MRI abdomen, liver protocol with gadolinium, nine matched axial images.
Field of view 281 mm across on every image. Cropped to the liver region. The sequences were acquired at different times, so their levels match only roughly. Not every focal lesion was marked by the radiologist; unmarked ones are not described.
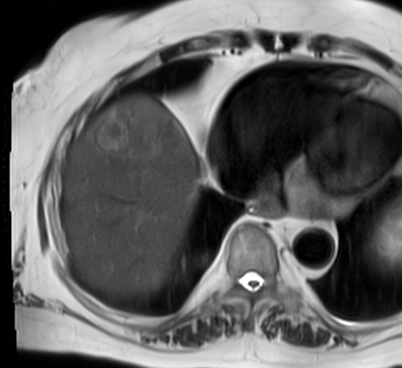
Image 1: Single-shot T2 without fat suppression.
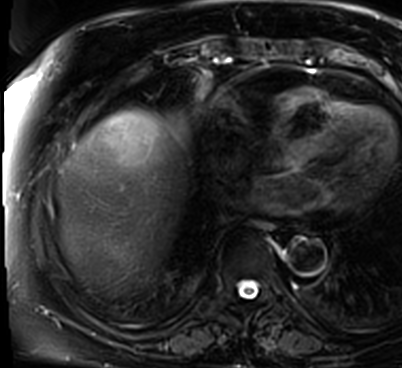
Image 2: T2 fat-sat. An observation of 57 mm in segment 8 is brighter than the liver on T2.
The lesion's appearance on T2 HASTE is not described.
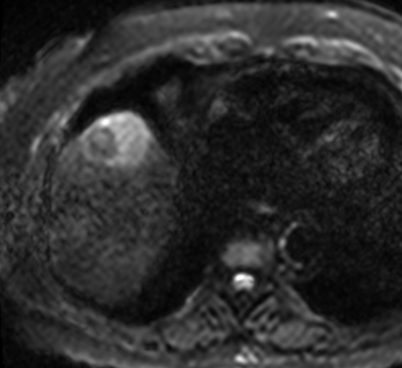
Image 3: DWI at low b-value (b = 50 s/mm²).
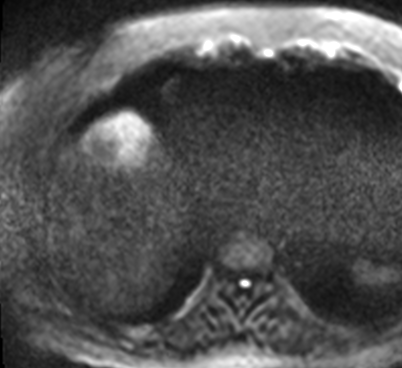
Image 4: Diffusion-weighted, high b-value, b800. The observation is brighter than the liver on high b-value diffusion.
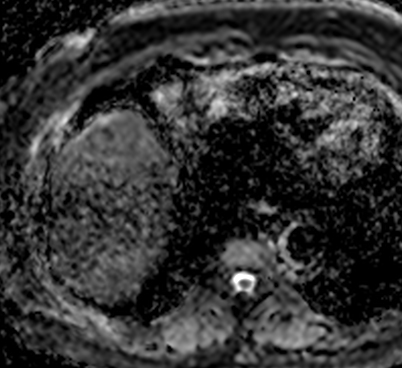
Image 5: Apparent diffusion coefficient map. The observation is visible on the ADC map.
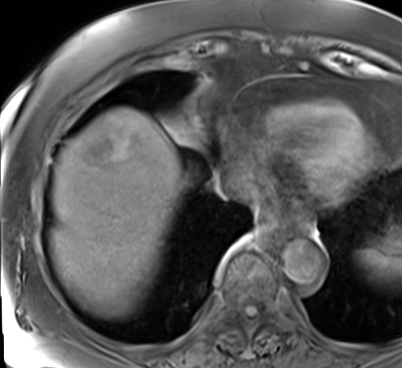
Image 6: Fat-suppressed T1 before contrast. The observation is about isointense to the liver on pre-contrast T1.
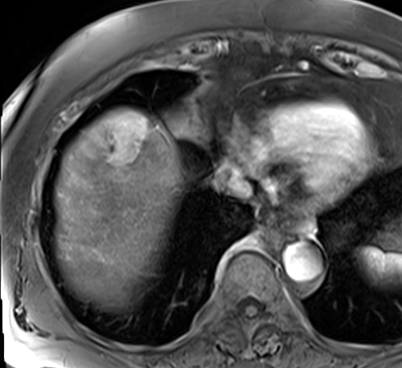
Image 7: T1 fat-sat after contrast, arterial phase. The observation enhances more than the liver in the arterial phase.
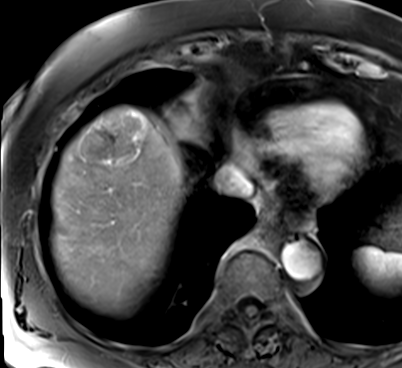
Image 8: Portal venous phase T1 with fat suppression. The observation is darker than the liver in the portal venous phase (washout) and has an enhancing capsule.
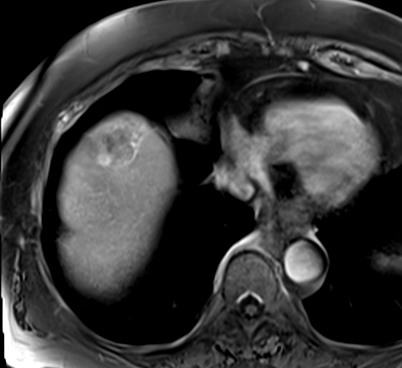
Image 9: Delayed phase T1 with fat suppression. The observation washes out in the delayed phase.
- Impression: 57 mm segment 8 observation. Major LI-RADS features recorded: arterial phase hyperenhancement, washout and an enhancing capsule. Further features on the exam: mosaic architecture and fat in the lesion. LI-RADS LR-5. Diagnosed as hepatocellular carcinoma on imaging.